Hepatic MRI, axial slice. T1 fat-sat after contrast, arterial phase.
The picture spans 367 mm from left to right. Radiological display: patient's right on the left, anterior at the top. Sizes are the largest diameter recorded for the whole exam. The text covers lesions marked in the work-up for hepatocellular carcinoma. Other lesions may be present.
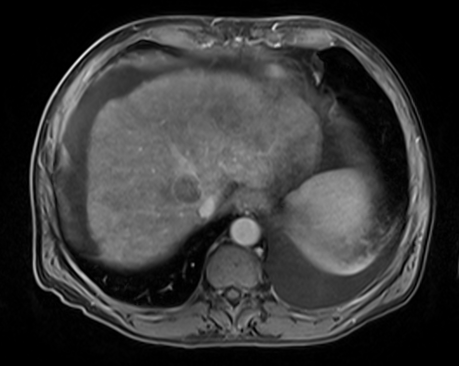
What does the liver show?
A lesion of 2.8 cm in segment 8 is seen. It is darker than the liver in the arterial phase. Arterial phase hyperenhancement was recorded for this lesion but is not obvious on this image.
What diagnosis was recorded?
With all sequences, the radiologist's category is LR-5 (definitely HCC). Biopsy: hepatocellular carcinoma.